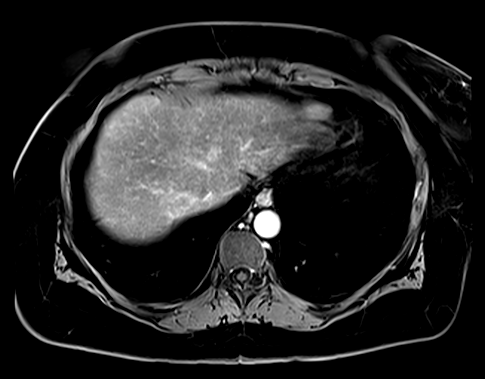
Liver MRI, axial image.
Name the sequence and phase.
T1 fat-sat after contrast, delayed phase.
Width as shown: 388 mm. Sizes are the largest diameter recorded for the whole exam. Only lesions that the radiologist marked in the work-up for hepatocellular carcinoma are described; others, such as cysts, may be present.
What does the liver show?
This patient had no HCC. The liver is cirrhotic.